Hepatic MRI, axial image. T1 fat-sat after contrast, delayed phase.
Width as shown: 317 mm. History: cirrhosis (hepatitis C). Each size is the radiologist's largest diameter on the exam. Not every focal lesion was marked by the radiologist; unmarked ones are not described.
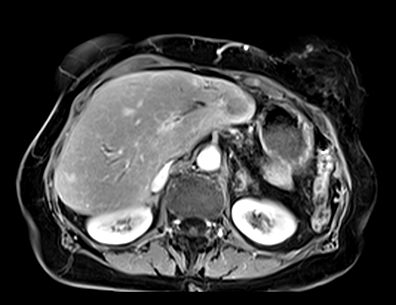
Reading: There is an observation of 32 mm in the liver. It shows washout in the delayed phase and has an enhancing capsule.
Impression: Reading of the full exam: LR-5 (definitely HCC). Biopsy showed moderately differentiated hepatocellular carcinoma.